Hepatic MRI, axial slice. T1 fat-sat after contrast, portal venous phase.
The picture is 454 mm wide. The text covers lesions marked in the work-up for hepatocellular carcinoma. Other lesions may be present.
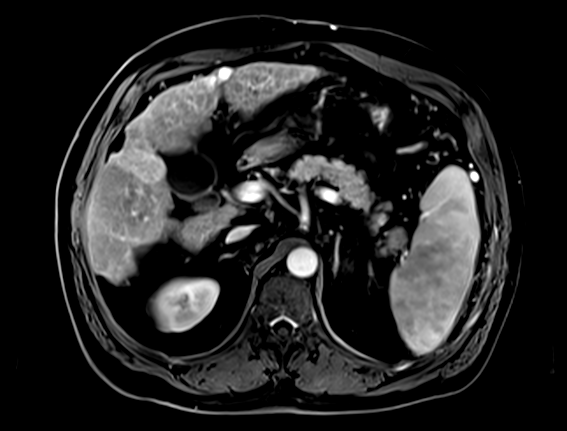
Reading: A 4.8 cm segment 5 lesion is seen. It is brighter than the liver in the portal venous phase. An enhancing capsule in the portal venous phase was recorded for this lesion. Washout in the portal venous phase was recorded for this lesion but is not obvious on this image.